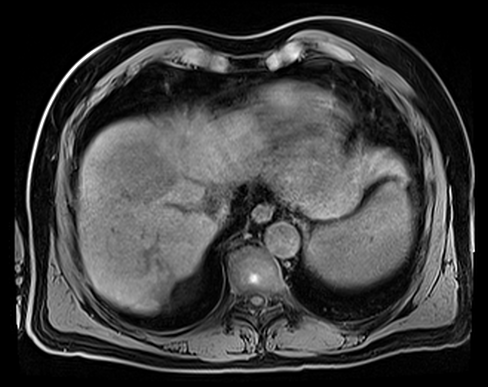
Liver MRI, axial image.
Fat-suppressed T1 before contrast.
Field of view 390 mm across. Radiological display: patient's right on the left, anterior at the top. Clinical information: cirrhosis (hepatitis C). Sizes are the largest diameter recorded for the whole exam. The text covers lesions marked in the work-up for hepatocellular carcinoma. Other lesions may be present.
FINDINGS: This image shows a 7.0 cm observation in segment 8. It is darker than the liver on pre-contrast T1.
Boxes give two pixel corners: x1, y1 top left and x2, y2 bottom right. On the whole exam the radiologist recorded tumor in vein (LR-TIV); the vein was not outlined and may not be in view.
Bounding box of the observation: x1=99 y1=142 x2=175 y2=201.
Summary: Recorded as hepatocellular carcinoma.